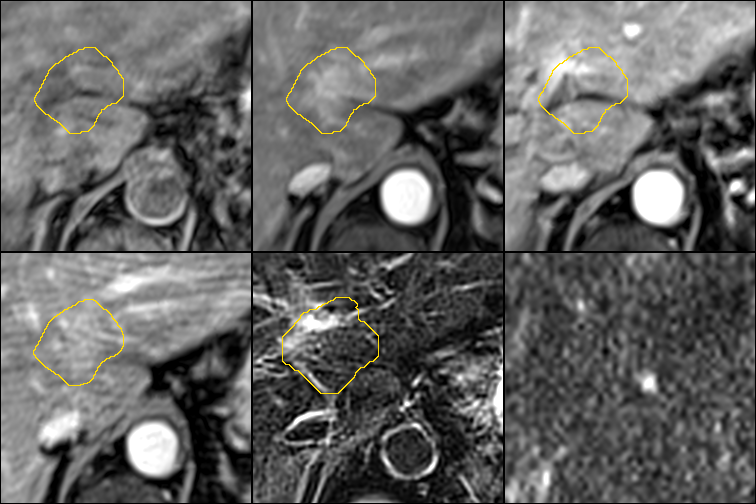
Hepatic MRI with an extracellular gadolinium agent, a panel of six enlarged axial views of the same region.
Top row, left to right: pre-contrast T1; arterial phase; portal venous phase. Bottom row: delayed phase; fat-suppressed T2; high-b DWI.
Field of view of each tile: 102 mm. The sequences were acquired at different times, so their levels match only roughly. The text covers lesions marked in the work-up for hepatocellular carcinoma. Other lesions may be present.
FINDINGS: This image shows a lesion in segments 2 and 4. It has nearly the same signal as the liver on pre-contrast T1. It is hyperenhancing in the arterial phase. It is darker than the liver in the portal venous phase (washout) and has an enhancing capsule. It has nearly the same signal as the liver in the delayed phase. It is slightly brighter than the liver on T2.
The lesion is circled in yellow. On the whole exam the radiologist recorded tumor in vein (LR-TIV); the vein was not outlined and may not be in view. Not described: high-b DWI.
Conclusion: Lesion in segments 2 and 4. Biopsy: well differentiated hepatocellular carcinoma.